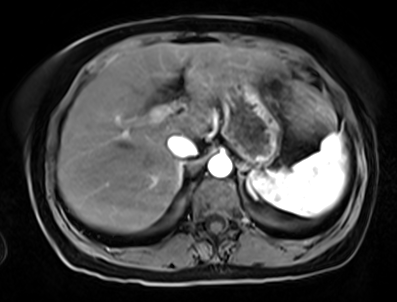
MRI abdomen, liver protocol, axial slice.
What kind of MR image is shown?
T1 fat-sat after contrast, arterial phase.
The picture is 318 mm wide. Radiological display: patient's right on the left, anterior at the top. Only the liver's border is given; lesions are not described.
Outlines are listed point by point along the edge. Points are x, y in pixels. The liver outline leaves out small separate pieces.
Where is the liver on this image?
The liver's border passes through 157,46 217,46 232,50 268,54 276,57 276,64 272,78 256,75 242,77 226,88 215,99 204,100 196,99 189,93 186,75 187,68 185,65 181,65 177,69 175,75 164,84 162,91 146,103 139,115 144,122 158,126 176,117 194,104 204,104 208,108 208,119 206,124 196,134 172,132 165,139 164,146 174,159 173,165 175,169 174,187 169,200 157,217 143,226 136,228 121,228 99,224 79,212 67,198 62,187 60,180 60,166 66,133 80,100 86,91 103,74 124,58 150,50. A separate part of the liver in this plane: 295,82 316,91 328,101 334,113 335,126 333,130 313,130 308,134 298,135 292,129 293,123 286,110 285,96 280,89.